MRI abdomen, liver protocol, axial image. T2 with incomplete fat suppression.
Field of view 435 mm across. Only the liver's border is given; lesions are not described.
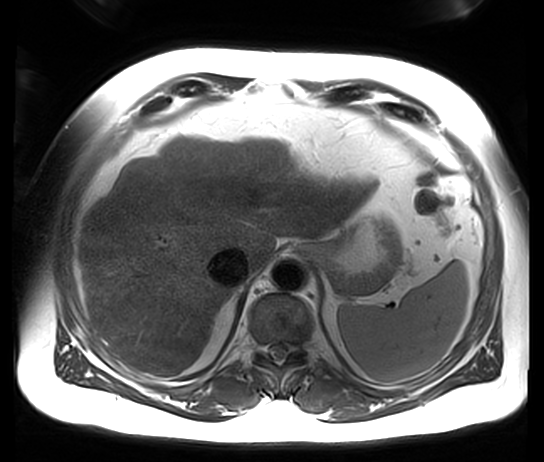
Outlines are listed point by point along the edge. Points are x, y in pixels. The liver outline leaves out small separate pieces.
Liver outline: 179,133 201,135 214,140 227,141 244,138 276,138 284,141 296,153 300,164 310,170 333,178 369,177 375,182 375,187 370,196 340,214 322,229 300,234 276,235 263,258 250,270 245,269 245,251 241,245 227,243 220,248 206,264 206,273 212,279 227,286 214,315 214,327 206,336 202,345 183,364 165,369 154,369 133,364 123,355 118,354 98,329 89,311 86,290 79,271 79,246 81,244 81,232 91,212 98,202 111,194 124,171 131,165 147,158 159,148 166,146.